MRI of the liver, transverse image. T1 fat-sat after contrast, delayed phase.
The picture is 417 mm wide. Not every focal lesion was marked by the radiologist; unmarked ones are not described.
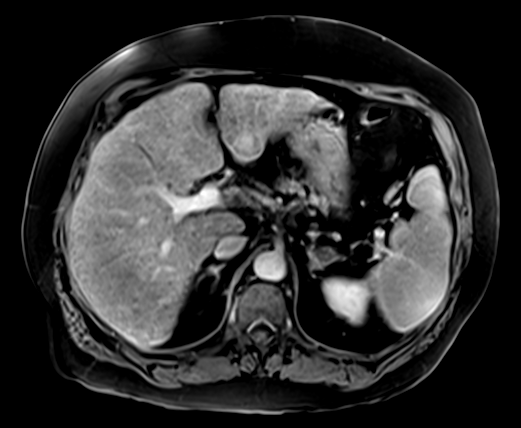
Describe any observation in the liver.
A lesion of 25 mm in segment III is seen. It is brighter than the liver in the delayed phase. The radiologist also recorded an enhancing capsule in the delayed phase. Washout in the delayed phase was recorded for this lesion but is not obvious on this image.
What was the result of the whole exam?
With all sequences, the radiologist's category is LR-5, definitely HCC. HCC by imaging criteria.